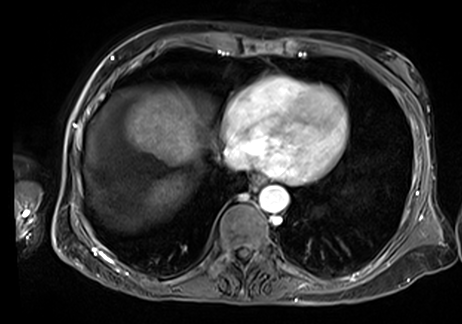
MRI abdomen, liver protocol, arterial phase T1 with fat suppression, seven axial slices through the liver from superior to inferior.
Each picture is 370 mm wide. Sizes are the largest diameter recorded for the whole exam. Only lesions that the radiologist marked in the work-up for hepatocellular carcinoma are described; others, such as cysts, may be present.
1.
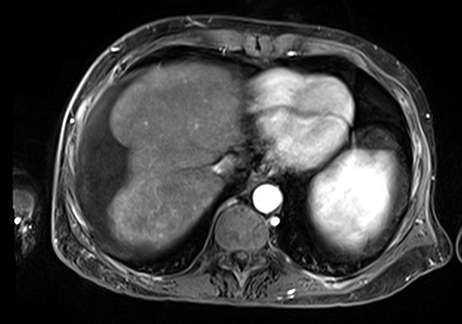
2.
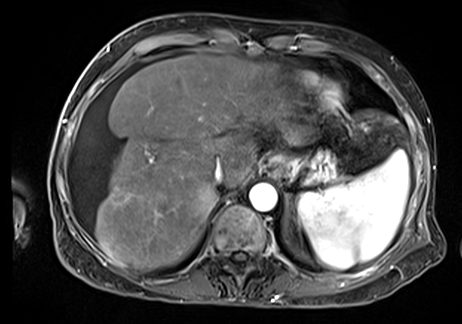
3.
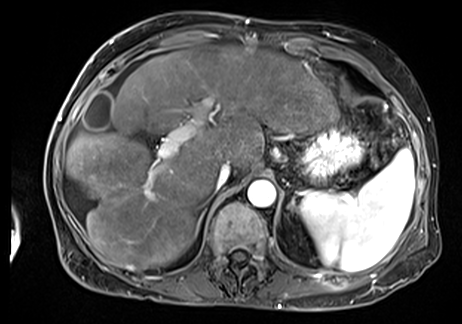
4.
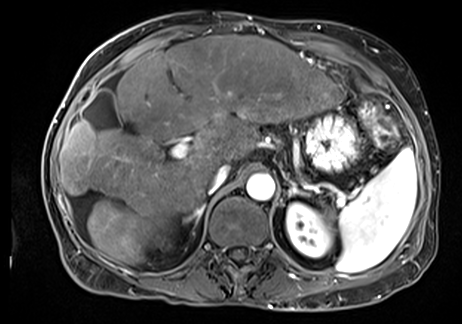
5.
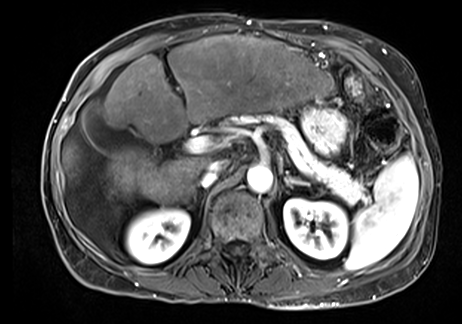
6.
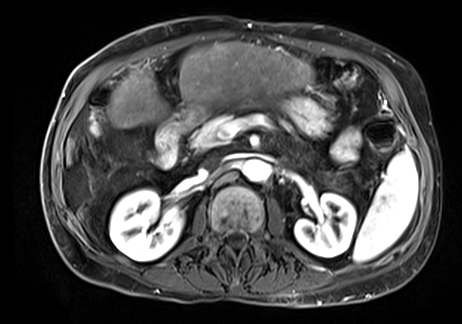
7.
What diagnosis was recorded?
No HCC was found on this exam. Background: cirrhosis.